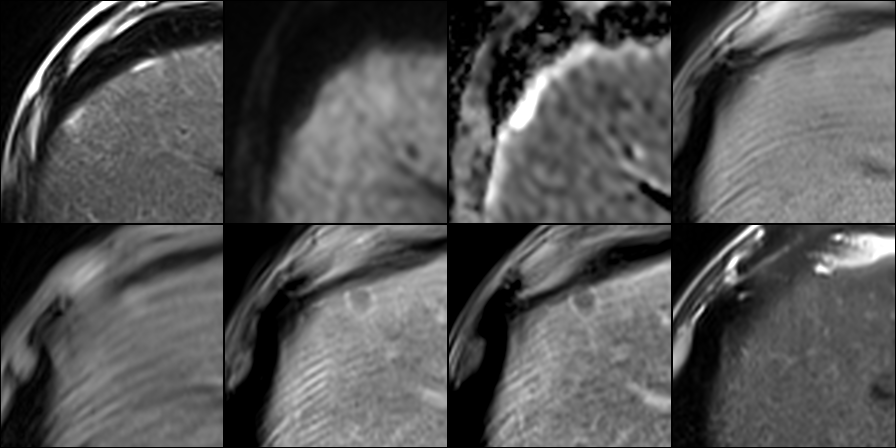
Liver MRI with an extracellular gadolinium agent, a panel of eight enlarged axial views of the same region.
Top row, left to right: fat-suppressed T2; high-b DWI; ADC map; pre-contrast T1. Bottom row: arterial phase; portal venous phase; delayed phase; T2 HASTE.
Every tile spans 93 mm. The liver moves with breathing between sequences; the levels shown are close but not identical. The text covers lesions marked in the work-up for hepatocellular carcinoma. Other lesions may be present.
Reading: There is a 17 mm lesion in segment 8. It is hyperenhancing in the arterial phase. It is darker than the liver in the portal venous phase (washout) and has an enhancing capsule. It shows washout in the delayed phase. It is not visible on T2 or on pre-contrast T1.
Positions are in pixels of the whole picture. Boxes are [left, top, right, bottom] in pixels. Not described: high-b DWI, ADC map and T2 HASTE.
Position of the lesion on the arterial phase tile: [125, 288, 146, 320]. Position of the lesion on the delayed phase tile: [568, 285, 598, 319].
Conclusion: 17 mm lesion in segment 8. LR-5, definitely HCC. HCC by imaging criteria.